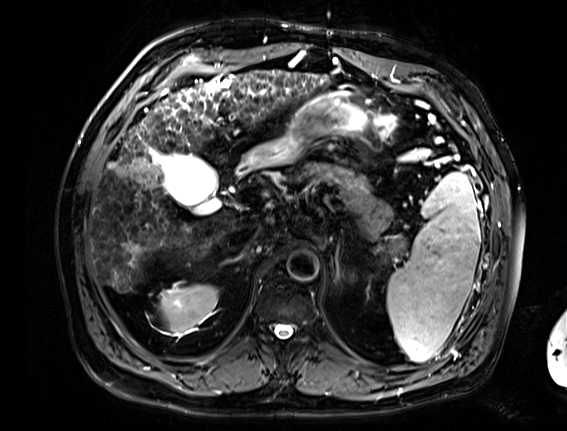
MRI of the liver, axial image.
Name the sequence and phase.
T2 fat-sat.
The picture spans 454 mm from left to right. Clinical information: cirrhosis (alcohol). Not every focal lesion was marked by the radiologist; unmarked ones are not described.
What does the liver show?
There is a 48 mm observation in segment 5. It is slightly brighter than the liver on T2.
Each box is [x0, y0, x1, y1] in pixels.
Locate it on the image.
The observation lies within [107, 157, 160, 188].
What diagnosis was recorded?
On the whole exam it was read as LR-5, definitely HCC. Biopsy: well differentiated hepatocellular carcinoma.